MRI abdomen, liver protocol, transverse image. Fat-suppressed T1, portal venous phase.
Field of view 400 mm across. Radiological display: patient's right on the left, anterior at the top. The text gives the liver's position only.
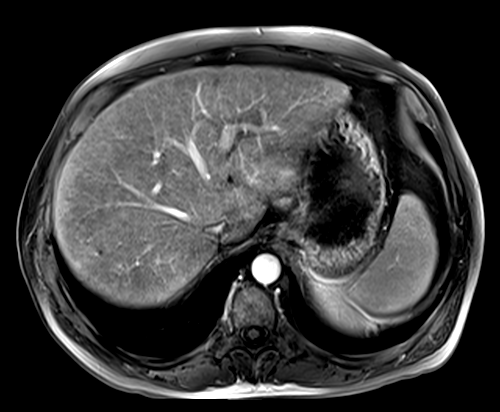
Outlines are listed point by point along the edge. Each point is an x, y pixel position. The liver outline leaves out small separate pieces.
The liver's border passes through 227,71 321,72 348,91 347,105 339,119 329,128 323,137 314,157 309,163 308,170 301,181 300,187 295,193 293,200 266,217 251,231 243,234 214,262 204,264 179,287 176,287 168,295 154,301 104,301 96,299 84,289 80,280 71,271 55,241 54,202 57,196 55,191 55,177 77,134 99,110 113,101 134,93 143,82 154,79 166,79 173,76 203,76 206,74 217,74 219,72.